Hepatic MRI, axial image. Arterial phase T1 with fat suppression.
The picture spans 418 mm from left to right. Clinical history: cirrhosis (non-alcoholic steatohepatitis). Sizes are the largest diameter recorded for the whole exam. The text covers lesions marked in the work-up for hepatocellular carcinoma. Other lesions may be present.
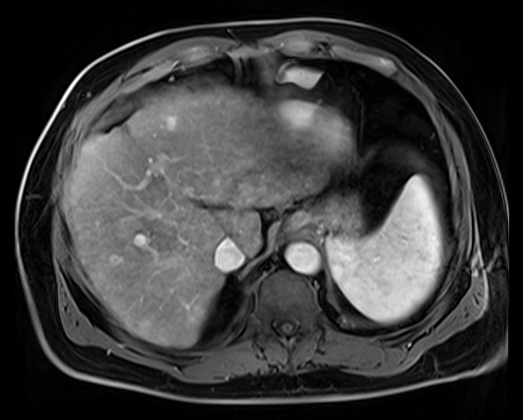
{"findings": "This image shows a nodule in segment II. It is hyperenhancing in the arterial phase. This slice passes off its center.",
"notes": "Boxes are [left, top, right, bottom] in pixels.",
"position": "Position of the nodule: [168, 116, 175, 131].", "impression": "With all sequences, the radiologist's category is LR-4, probably HCC. The radiologist's working diagnosis was a dysplastic nodule."}